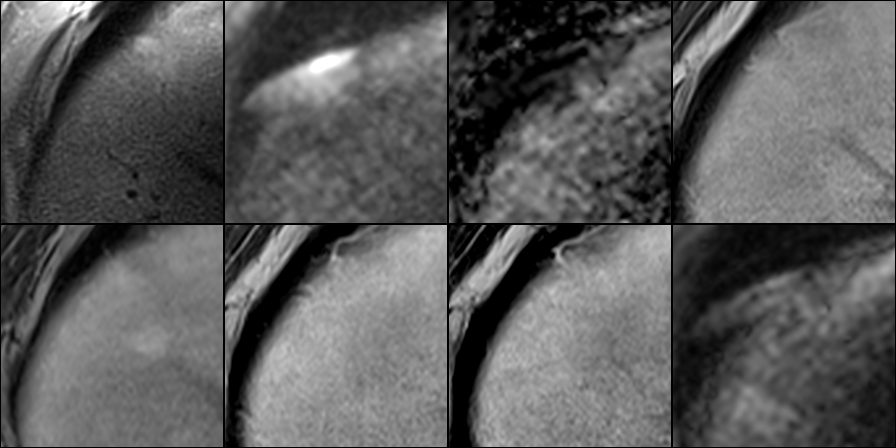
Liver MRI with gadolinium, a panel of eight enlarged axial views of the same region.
Tiles from left to right. Upper row: fat-suppressed T2; high-b DWI; ADC map; pre-contrast T1. Lower row: arterial phase; portal venous phase; delayed phase; low-b DWI.
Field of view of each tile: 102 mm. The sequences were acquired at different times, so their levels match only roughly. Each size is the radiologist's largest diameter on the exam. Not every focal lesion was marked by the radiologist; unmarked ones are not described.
{"findings": "There is a lesion of 15 mm in segment VIII. It is mildly hyperintense on pre-contrast T1. It is hyperenhancing in the arterial phase. It is not visible on T2, on high b-value diffusion, in the portal venous phase or in the delayed phase.",
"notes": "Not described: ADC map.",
"impression": "15 mm lesion in segment VIII. LR-3 (intermediate probability of malignancy). Recorded as a presumed dysplastic nodule; not diagnosed as HCC."}